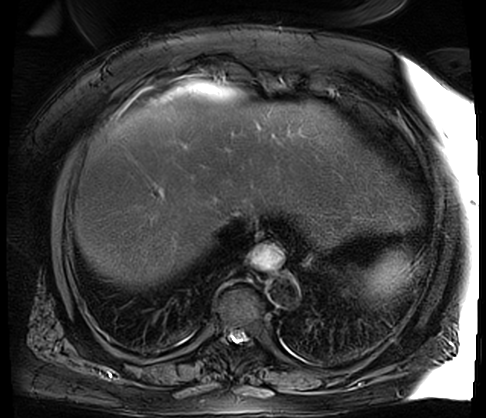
Liver MRI, axial slice.
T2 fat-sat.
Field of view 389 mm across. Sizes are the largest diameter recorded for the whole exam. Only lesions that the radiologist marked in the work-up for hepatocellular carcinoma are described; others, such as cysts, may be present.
Conclusion: This patient had no HCC. No cirrhosis was recorded.
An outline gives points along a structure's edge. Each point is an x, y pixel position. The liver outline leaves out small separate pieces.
The outline of the liver runs through (191, 98) (203, 99) (220, 104) (237, 103) (245, 106) (252, 104) (255, 107) (313, 106) (323, 110) (357, 142) (373, 153) (383, 163) (383, 166) (388, 173) (411, 196) (418, 211) (424, 219) (410, 228) (391, 228) (388, 226) (362, 228) (345, 234) (332, 245) (325, 245) (288, 211) (263, 211) (254, 217) (232, 214) (210, 233) (202, 249) (191, 260) (173, 272) (141, 284) (121, 283) (106, 277) (90, 266) (81, 246) (80, 236) (78, 234) (78, 197) (80, 195) (87, 168) (89, 167) (90, 162) (104, 136) (137, 109) (150, 110) (176, 101).